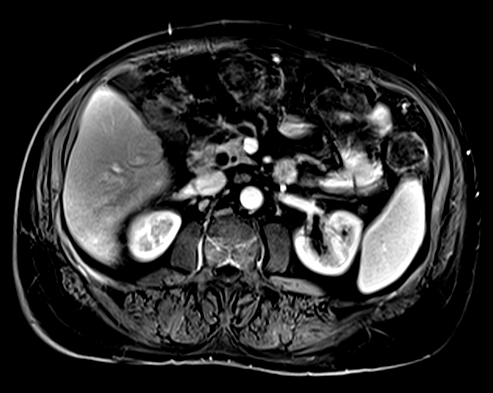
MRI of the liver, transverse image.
Fat-suppressed T1, portal venous phase.
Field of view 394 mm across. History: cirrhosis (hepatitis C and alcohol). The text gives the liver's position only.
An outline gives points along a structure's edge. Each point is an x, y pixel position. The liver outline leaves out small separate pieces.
Liver outline: (99, 93) (110, 93) (114, 97) (120, 99) (143, 129) (156, 140) (160, 160) (165, 166) (165, 182) (154, 193) (132, 207) (118, 223) (117, 230) (115, 232) (115, 259) (112, 262) (99, 259) (80, 244) (72, 229) (71, 221) (68, 217) (68, 209) (66, 207) (69, 165) (77, 143) (82, 135) (83, 124) (86, 120) (91, 104).